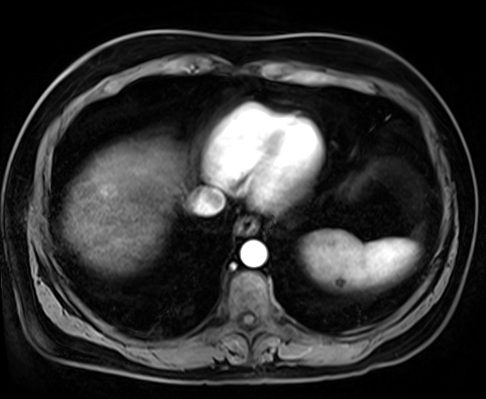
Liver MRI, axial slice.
T1 fat-sat after contrast, arterial phase.
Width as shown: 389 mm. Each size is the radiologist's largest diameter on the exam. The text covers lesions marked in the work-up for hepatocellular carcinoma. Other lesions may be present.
Reading: This image shows a nodule of 14 mm in segment VIII. It shows arterial phase hyperenhancement.
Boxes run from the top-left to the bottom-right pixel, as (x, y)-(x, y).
The nodule lies within (102, 185)-(116, 196).
Conclusion: On the whole exam it was read as LR-4 (probably HCC). Recorded as a presumed dysplastic nodule; not diagnosed as HCC.